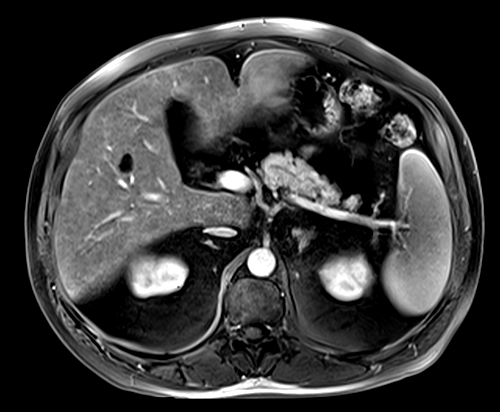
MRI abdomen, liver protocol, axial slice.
Fat-suppressed T1, portal venous phase.
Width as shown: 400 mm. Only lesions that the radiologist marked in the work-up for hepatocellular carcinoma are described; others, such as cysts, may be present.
- Findings: There is a 42 mm observation in segment III. It is about isointense to the liver in the portal venous phase. It is cut away from its widest part here. An enhancing capsule in the portal venous phase was recorded for this lesion. Washout in the portal venous phase was recorded for this lesion and is subtle at most on this image.
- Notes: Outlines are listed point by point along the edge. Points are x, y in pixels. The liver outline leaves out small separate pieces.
- Impression: On the whole exam it was read as LI-RADS category LR-5 (definitely HCC). Diagnosed as hepatocellular carcinoma on imaging.
Liver outline: 283,51 298,51 301,54 303,63 300,74 289,87 259,106 249,109 216,142 205,142 178,116 173,124 173,146 184,173 198,180 199,183 239,188 245,191 251,202 256,206 256,217 250,229 240,231 238,229 216,228 167,235 150,243 113,284 86,296 74,293 65,281 65,268 59,254 60,215 65,198 65,163 77,131 99,99 113,90 127,76 148,65 188,57 214,57 225,70 231,84 236,89 243,62 248,57.